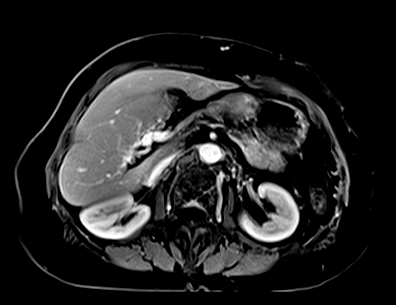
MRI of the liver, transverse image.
Fat-suppressed T1, portal venous phase.
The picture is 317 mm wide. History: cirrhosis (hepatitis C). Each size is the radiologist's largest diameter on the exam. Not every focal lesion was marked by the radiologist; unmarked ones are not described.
Description: There is a mass of 32 mm in the liver. It can be seen in the portal venous phase.
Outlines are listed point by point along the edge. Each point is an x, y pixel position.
The outline of the mass runs through 236,93 246,93 251,95 254,99 254,111 251,116 230,117 224,113 222,108 224,99 227,96 234,95.
Summary: Reading of the full exam: LR-5, definitely HCC. Biopsy showed moderately differentiated hepatocellular carcinoma.